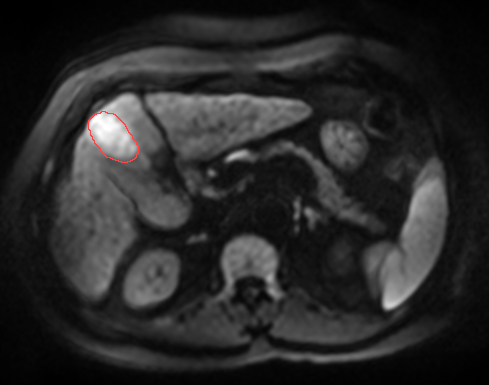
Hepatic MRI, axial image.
Diffusion-weighted, high b-value (b = 800 s/mm²).
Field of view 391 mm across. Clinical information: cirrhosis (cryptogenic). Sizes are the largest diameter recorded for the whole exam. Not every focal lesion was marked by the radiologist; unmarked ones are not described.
Reading: A 4.5 cm lesion in segment 4 is seen. It is hyperintense on high b-value diffusion.
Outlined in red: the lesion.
Conclusion: With all sequences, the radiologist's category is LR-5, definitely HCC. HCC by imaging criteria.